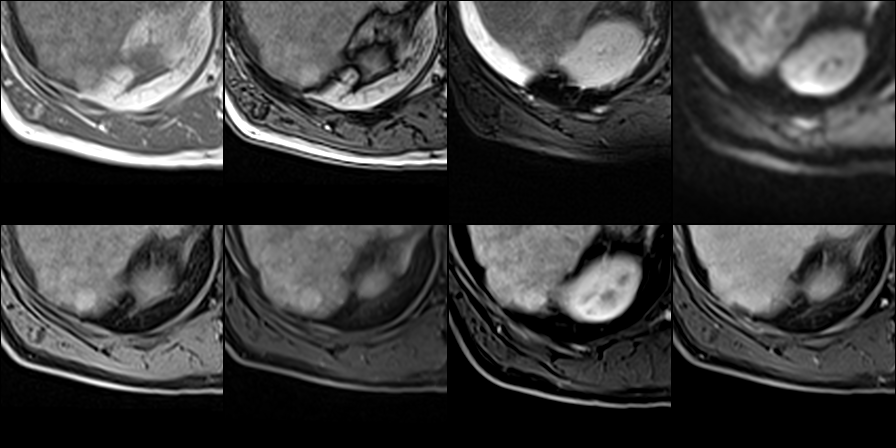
MRI abdomen, liver protocol with extracellular contrast, a panel of eight enlarged axial views of the same region.
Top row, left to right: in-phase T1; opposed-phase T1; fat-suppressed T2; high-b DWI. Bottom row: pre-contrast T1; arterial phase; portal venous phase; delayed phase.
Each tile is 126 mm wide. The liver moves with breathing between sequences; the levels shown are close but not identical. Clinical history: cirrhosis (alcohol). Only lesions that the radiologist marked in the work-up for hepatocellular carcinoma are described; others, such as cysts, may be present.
There is a 1.6 cm segment 7 lesion. It is brighter than the liver on pre-contrast T1. It is hyperintense in the arterial phase. It remains hyperintense to the liver in the portal venous phase without washout and shows no capsule. It cannot be told from the liver on high b-value diffusion or in the delayed phase.
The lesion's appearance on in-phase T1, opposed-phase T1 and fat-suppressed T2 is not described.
Major LI-RADS features recorded: arterial phase hyperenhancement. LR-3, intermediate probability of malignancy. The radiologist's working diagnosis was a dysplastic nodule.